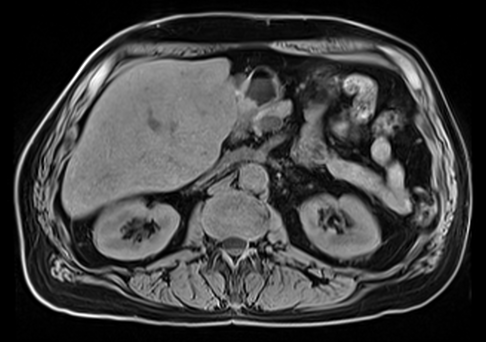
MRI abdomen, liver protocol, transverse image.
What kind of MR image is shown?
Unenhanced T1 fat-sat.
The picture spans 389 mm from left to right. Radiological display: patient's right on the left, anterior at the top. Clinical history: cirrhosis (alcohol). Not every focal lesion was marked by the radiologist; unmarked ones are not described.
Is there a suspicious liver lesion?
No hepatocellular carcinoma was diagnosed in this patient.